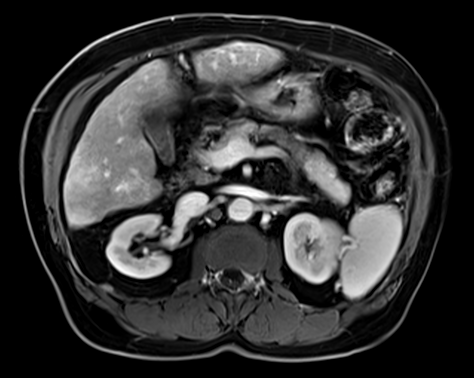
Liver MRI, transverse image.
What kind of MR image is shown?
Fat-suppressed T1, portal venous phase.
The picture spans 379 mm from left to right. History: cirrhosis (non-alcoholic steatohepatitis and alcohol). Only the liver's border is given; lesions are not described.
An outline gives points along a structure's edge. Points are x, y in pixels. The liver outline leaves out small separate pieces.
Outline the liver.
The liver's border passes through 157,62 161,62 163,64 168,73 174,79 178,89 177,100 154,109 144,117 140,126 140,141 150,157 148,177 154,185 160,188 160,192 154,198 147,199 139,204 113,205 110,208 105,208 95,220 86,221 80,224 76,223 69,213 68,181 72,161 78,152 84,137 93,123 100,106 110,99 114,93 116,93 133,77. Another part of it: 227,46 261,47 269,52 276,53 277,57 264,67 245,74 237,79 196,80 191,55 200,52 210,52.